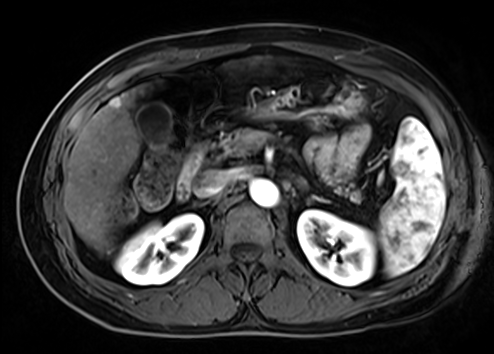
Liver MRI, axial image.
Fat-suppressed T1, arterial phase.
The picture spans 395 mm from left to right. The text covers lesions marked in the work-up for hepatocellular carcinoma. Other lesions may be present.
12 mm segment 5 lesion. It is hyperenhancing in the arterial phase.
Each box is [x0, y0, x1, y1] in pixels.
Bounding box of the lesion: [109, 97, 121, 107]. With all sequences, the radiologist's category is LR-5, definitely HCC. Diagnosed as hepatocellular carcinoma on imaging.